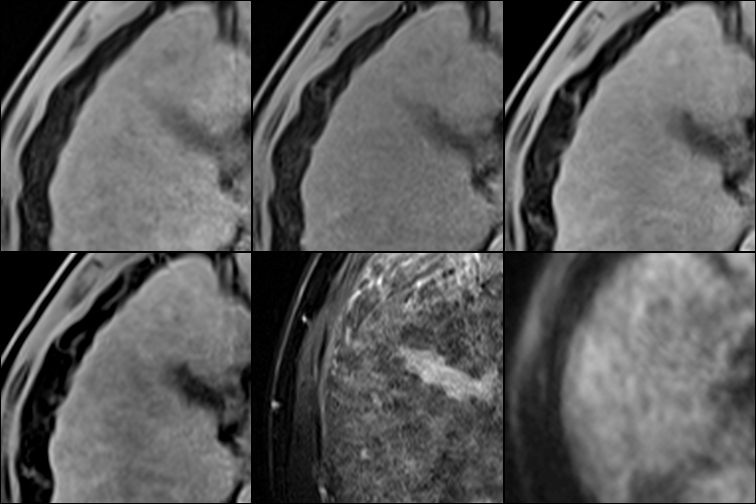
MRI abdomen, liver protocol with an extracellular gadolinium agent, a panel of six enlarged axial views of the same region.
Tiles from left to right. Upper row: pre-contrast T1; arterial phase; portal venous phase. Lower row: delayed phase; fat-suppressed T2; high-b DWI.
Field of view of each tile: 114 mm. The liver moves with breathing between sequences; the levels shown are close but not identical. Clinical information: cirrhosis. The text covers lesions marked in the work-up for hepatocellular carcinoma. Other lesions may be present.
This patient had no HCC.